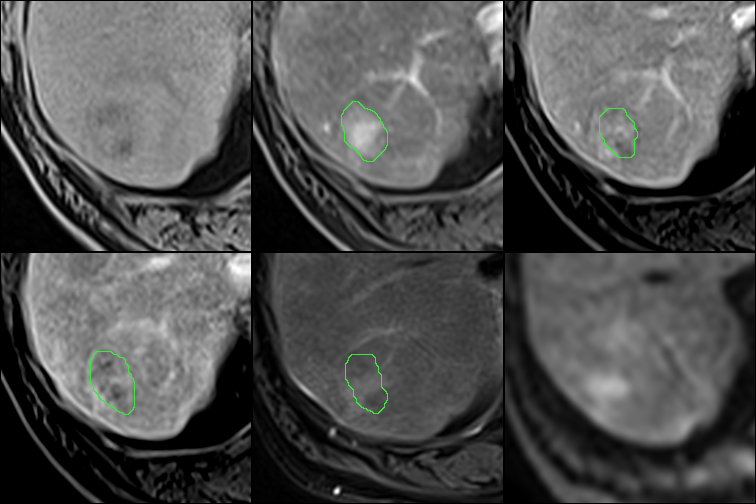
Liver MRI with an extracellular gadolinium agent, a panel of six enlarged axial views of the same region.
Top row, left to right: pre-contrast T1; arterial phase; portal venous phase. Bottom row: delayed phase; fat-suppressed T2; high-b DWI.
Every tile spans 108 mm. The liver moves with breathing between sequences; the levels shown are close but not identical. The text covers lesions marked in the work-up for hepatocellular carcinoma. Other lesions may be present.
- Findings: There is an observation of 30 mm in segment VII. It is hyperenhancing in the arterial phase. It is about isointense to the liver in the portal venous phase. It is darker than the liver in the delayed phase (washout). It is slightly brighter than the liver on T2. An enhancing capsule was recorded for this lesion.
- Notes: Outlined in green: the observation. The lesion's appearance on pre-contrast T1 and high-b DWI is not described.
- Impression: 30 mm observation in segment VII. Major features: arterial phase hyperenhancement, washout and an enhancing capsule. Also recorded: fat in the lesion. LI-RADS LR-5. HCC by imaging criteria.